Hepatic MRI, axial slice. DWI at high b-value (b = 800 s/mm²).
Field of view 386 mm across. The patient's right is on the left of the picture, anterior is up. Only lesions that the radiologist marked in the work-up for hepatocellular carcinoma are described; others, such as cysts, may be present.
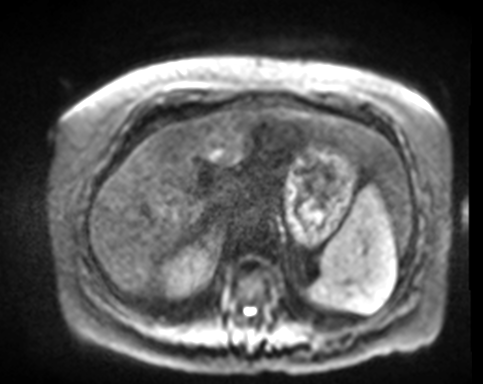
There is a 44 mm segment IV mass. It is brighter than the liver on high b-value diffusion.
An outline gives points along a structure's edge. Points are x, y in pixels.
Outline of the mass: 227,130 237,132 250,142 248,152 234,166 225,166 219,162 212,162 208,157 204,145 206,139 211,134. Reading of the full exam: LI-RADS LR-5. HCC by imaging criteria.